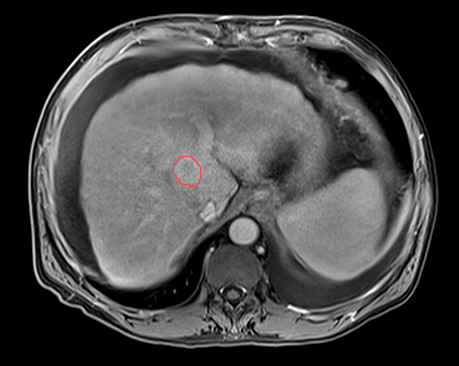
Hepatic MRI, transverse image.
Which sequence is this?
T1 fat-sat after contrast, portal venous phase.
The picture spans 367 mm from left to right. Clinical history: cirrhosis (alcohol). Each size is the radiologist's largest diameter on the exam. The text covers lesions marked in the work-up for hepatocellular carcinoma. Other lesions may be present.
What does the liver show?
2.4 cm segment VIII nodule. It is about isointense to the liver in the portal venous phase and has an enhancing capsule. Washout in the portal venous phase was recorded for this lesion and is subtle at most on this image.
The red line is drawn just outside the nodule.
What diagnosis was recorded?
Reading of the full exam: LR-5 (definitely HCC). Biopsy: hepatocellular carcinoma.